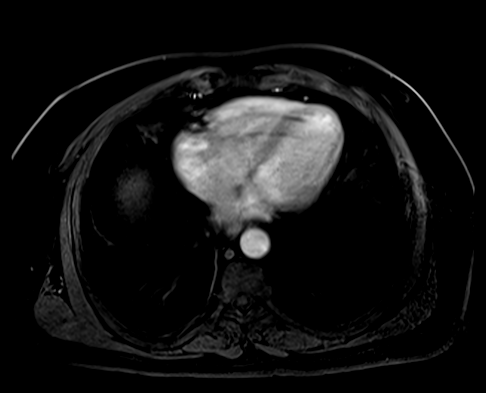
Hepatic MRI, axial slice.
Fat-suppressed T1, portal venous phase.
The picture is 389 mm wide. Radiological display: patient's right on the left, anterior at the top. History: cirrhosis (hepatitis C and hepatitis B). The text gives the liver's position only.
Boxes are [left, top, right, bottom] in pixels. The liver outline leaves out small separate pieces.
Bounding box of the liver: [120, 179, 151, 216].